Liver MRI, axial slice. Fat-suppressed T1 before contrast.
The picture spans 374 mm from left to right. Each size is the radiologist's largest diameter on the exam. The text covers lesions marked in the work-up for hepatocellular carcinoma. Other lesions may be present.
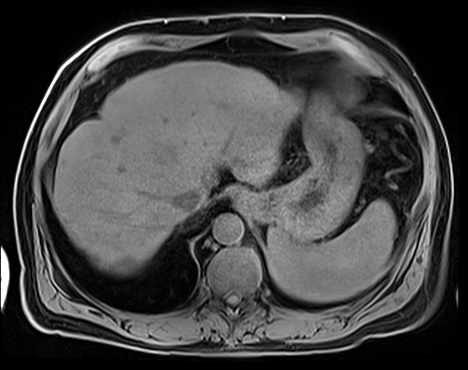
{"findings": "There is a lesion of 1.5 cm in segment 7. It has low signal on pre-contrast T1.",
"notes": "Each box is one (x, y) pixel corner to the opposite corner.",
"position": "Position of the lesion: (121, 256) to (135, 269)."}